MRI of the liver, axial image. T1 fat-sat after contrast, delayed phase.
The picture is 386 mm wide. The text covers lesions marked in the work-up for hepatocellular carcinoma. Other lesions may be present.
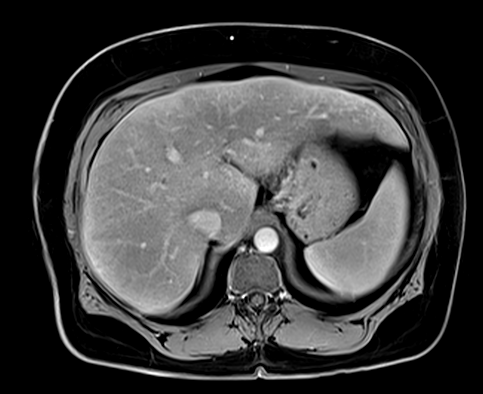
This patient had no HCC. The liver is cirrhotic.